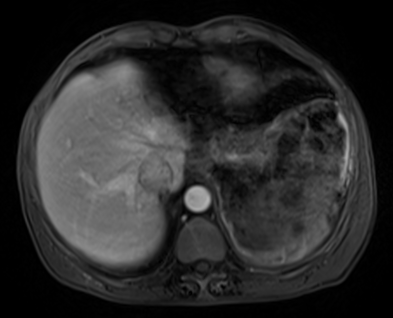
Hepatic MRI, transverse image.
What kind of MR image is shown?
T1 fat-sat, early after contrast.
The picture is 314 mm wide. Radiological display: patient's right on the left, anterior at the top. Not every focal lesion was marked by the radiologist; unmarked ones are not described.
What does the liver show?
No hepatocellular carcinoma was diagnosed in this patient. No cirrhosis was recorded.